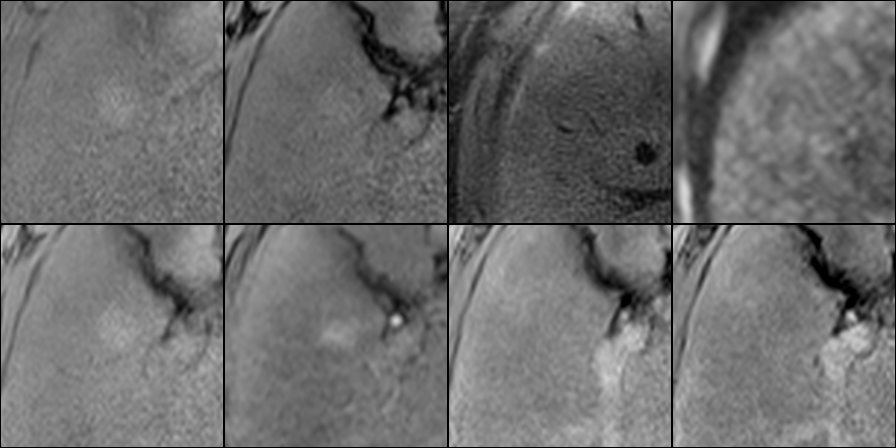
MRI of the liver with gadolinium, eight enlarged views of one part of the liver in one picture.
Top row, left to right: in-phase T1; opposed-phase T1; fat-suppressed T2; high-b DWI. Bottom row: pre-contrast T1; arterial phase; portal venous phase; delayed phase.
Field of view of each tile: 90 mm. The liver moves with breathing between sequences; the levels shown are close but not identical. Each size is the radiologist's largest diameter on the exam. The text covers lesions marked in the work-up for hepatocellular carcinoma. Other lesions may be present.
Findings: There is a 1.8 cm nodule in segment 5. It has high signal on pre-contrast T1. It enhances more than the liver in the arterial phase. It has no correlate on T2, on high b-value diffusion, in the portal venous phase or in the delayed phase.
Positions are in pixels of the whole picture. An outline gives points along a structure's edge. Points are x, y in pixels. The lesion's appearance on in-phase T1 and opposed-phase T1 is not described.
On the arterial phase tile, the outline of the nodule runs through (343, 319) (352, 319) (357, 325) (357, 336) (352, 344) (334, 344) (326, 337) (326, 328).
IMPRESSION: 1.8 cm segment 5 nodule. Major LI-RADS features recorded: arterial phase hyperenhancement. LI-RADS category LR-3 (intermediate probability of malignancy). Biopsy showed well differentiated hepatocellular carcinoma.